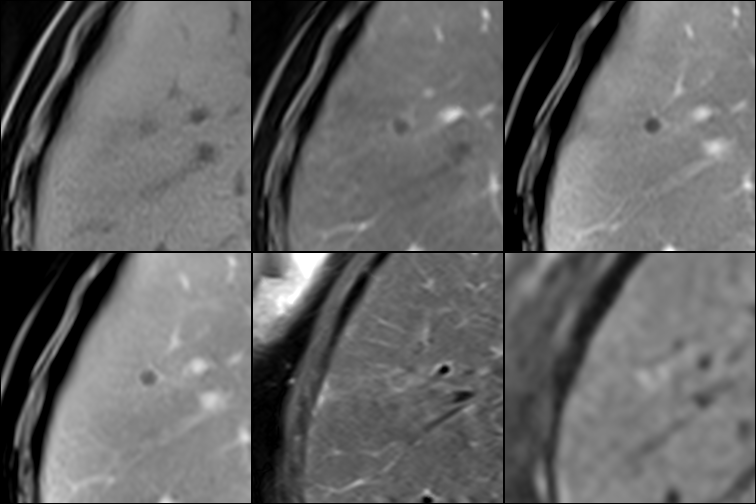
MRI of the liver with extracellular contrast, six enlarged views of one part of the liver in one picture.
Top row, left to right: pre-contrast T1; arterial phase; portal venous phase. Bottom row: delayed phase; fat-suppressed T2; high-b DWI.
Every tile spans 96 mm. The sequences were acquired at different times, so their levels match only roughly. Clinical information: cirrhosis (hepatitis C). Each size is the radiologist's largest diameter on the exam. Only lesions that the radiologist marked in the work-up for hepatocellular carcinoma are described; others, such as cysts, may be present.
A 1.2 cm segment VIII nodule is seen. It has low signal on pre-contrast T1. It enhances at its periphery in the arterial phase. It is darker than the liver in the portal venous phase. It is darker than the liver in the delayed phase. It is slightly brighter than the liver on T2. It is slightly brighter than the liver on high b-value diffusion. The radiologist also recorded an enhancing capsule. Also recorded: fat in the lesion. LI-RADS LR-4. The major features alone give LR-3; ancillary features allow a step up to LR-4. Biopsy showed moderately differentiated hepatocellular carcinoma.